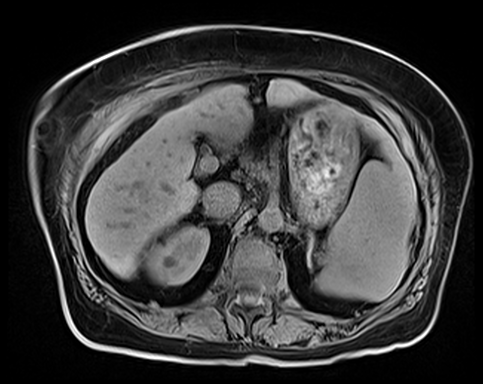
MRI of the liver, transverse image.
Unenhanced T1 fat-sat.
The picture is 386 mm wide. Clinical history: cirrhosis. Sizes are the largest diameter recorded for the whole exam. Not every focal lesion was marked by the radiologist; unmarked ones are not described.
{"findings": "This image shows a lesion of 44 mm in segment IV. It is hypointense on pre-contrast T1. This slice passes off its center.",
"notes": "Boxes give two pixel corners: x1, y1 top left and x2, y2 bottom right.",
"position": "The lesion lies within x1=216 y1=114 x2=248 y2=141.", "impression": "Reading of the full exam: LI-RADS category LR-5 (definitely HCC). Diagnosed as hepatocellular carcinoma on imaging."}